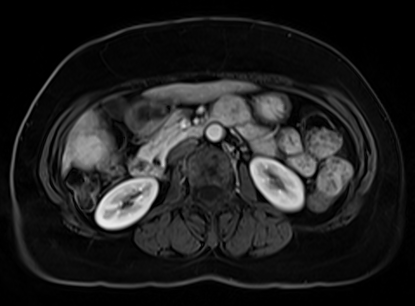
Hepatic MRI, axial slice.
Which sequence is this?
Arterial phase T1 with fat suppression.
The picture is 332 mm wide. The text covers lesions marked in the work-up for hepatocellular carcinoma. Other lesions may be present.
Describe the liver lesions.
A 47 mm segment V lesion is seen. It enhances more than the liver in the arterial phase. It is cut away from its widest part here.
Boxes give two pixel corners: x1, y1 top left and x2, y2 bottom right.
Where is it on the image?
The lesion lies within x1=74 y1=131 x2=108 y2=164.